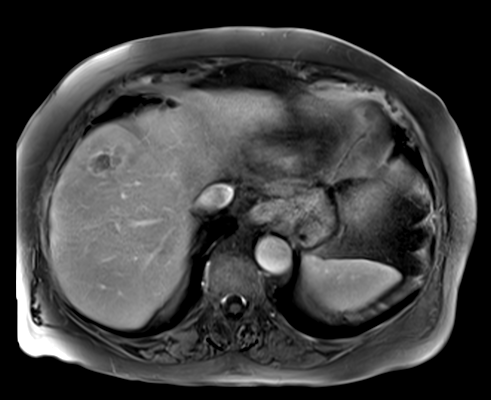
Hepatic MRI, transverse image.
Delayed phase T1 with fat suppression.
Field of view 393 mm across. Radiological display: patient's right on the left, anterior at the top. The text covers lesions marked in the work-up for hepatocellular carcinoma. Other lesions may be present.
FINDINGS: Mass of 5.7 cm in segment 8. It shows washout in the delayed phase and has an enhancing capsule. It is cut away from its widest part here.
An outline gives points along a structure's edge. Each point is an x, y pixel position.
The outline of the mass runs through (110, 142) (122, 142) (129, 145) (129, 153) (122, 168) (110, 175) (92, 174) (87, 168) (87, 159) (96, 150).